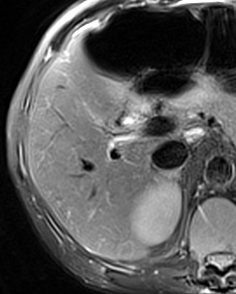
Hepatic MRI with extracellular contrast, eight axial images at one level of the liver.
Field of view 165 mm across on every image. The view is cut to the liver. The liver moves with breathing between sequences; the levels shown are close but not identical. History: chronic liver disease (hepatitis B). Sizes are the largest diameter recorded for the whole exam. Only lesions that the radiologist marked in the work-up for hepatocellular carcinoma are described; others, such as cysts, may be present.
Image 1: Fat-suppressed T2.
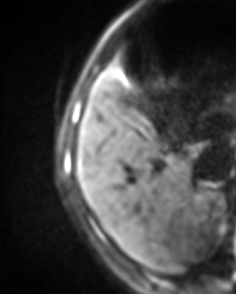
Image 2: DWI at high b-value, b800.
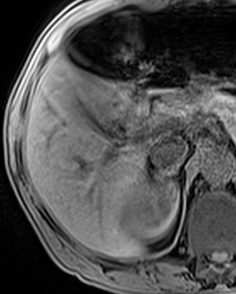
Image 3: Fat-suppressed T1 before contrast.
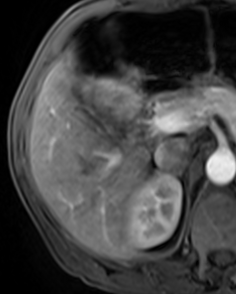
Image 4: First of three early post-contrast acquisitions.
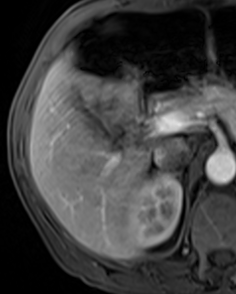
Image 5: Second of three early post-contrast acquisitions.
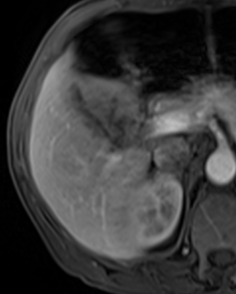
Image 6: Early after contrast, third of three in one breath-hold.
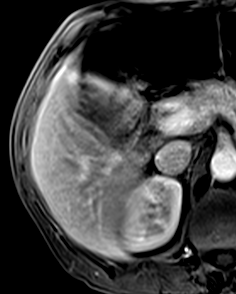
Image 7: Fat-suppressed T1, portal venous phase.
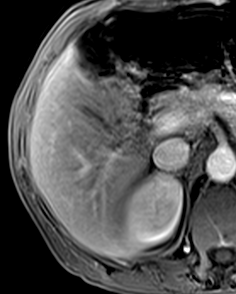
Image 8: T1 fat-sat after contrast, delayed phase.
Conclusion: This patient had no HCC.